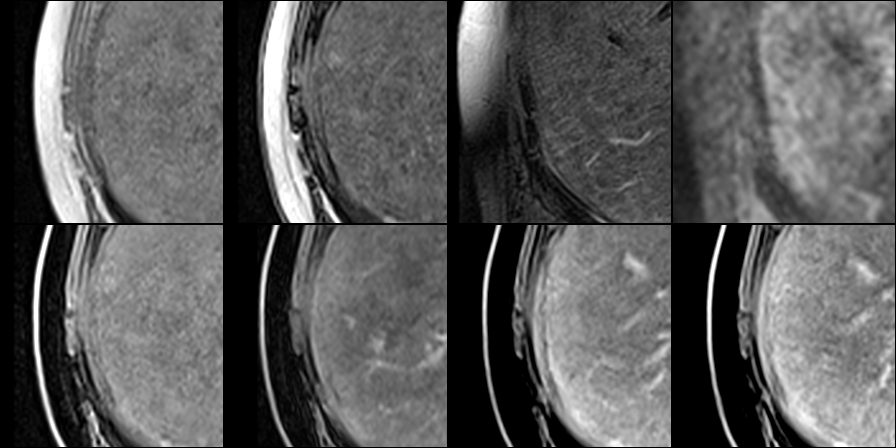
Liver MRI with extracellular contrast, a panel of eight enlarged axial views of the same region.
Tiles from left to right. Upper row: in-phase T1; opposed-phase T1; fat-suppressed T2; high-b DWI. Lower row: pre-contrast T1; arterial phase; portal venous phase; delayed phase.
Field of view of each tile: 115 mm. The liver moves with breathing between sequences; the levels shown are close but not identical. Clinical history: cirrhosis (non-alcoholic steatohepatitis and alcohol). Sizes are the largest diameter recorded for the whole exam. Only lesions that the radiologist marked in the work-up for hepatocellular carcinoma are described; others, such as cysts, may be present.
FINDINGS: This image shows a nodule of 1.2 cm in segment VII. It enhances more than the liver in the arterial phase. It cannot be told from the liver on T2, on high b-value diffusion, on pre-contrast T1, in the portal venous phase or in the delayed phase. It is small, is seen only after contrast and enhances in the arterial phase without washout, which fits nodule-like arterial phase hyperenhancement (NAPH).
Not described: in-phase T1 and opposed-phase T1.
Impression: 1.2 cm segment VII nodule. LI-RADS category LR-3 (intermediate probability of malignancy). Recorded as a presumed dysplastic nodule; not diagnosed as HCC.